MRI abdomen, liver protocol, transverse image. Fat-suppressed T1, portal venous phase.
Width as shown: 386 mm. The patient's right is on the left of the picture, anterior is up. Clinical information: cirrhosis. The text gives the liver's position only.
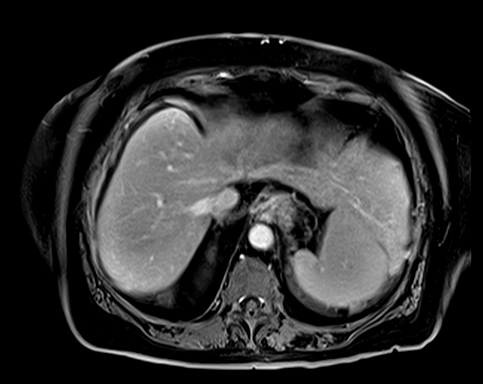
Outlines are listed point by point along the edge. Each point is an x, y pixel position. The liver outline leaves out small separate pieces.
Liver outline: (169, 113) (180, 113) (187, 120) (200, 142) (205, 141) (214, 133) (232, 127) (279, 126) (295, 138) (302, 138) (311, 132) (321, 132) (335, 136) (338, 139) (335, 160) (344, 151) (355, 148) (365, 148) (372, 154) (386, 160) (395, 169) (404, 187) (404, 243) (398, 264) (395, 267) (391, 266) (387, 249) (377, 232) (343, 202) (316, 199) (305, 190) (272, 174) (267, 174) (258, 180) (242, 177) (230, 180) (218, 189) (212, 190) (200, 201) (196, 209) (205, 217) (206, 222) (186, 258) (169, 279) (151, 287) (124, 285) (108, 269) (105, 263) (100, 248) (100, 221) (115, 179) (139, 135) (155, 119).